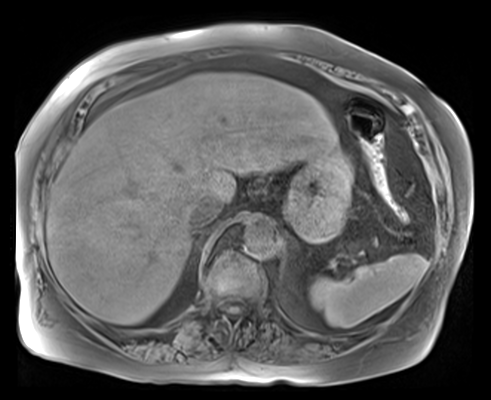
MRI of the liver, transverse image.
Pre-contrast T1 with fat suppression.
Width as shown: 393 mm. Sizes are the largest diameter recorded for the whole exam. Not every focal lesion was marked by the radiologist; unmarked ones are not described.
Description: 12 mm segment 6 lesion. It can be seen on pre-contrast T1. It is cut away from its widest part here.
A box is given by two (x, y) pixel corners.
Position of the lesion: (178, 249)-(184, 257).